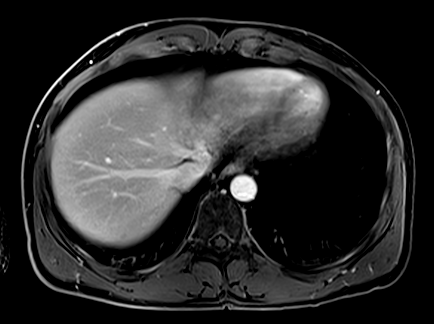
MRI abdomen, liver protocol, axial slice.
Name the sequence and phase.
T1 fat-sat after contrast, portal venous phase.
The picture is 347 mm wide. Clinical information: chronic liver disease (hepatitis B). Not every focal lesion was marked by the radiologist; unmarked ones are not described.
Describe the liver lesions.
No hepatocellular carcinoma was diagnosed in this patient.
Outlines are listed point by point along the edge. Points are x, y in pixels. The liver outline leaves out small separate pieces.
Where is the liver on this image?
The outline of the liver runs through 192,74 196,75 196,84 194,87 195,109 199,116 217,134 217,149 209,150 207,148 199,148 197,150 188,150 171,166 168,170 168,185 170,189 174,190 178,194 178,196 175,202 166,211 165,215 144,233 125,243 106,243 93,239 72,222 62,208 57,195 56,184 54,181 54,144 62,127 77,111 77,109 101,93 126,84 137,83 139,81 167,80 169,78 188,77.